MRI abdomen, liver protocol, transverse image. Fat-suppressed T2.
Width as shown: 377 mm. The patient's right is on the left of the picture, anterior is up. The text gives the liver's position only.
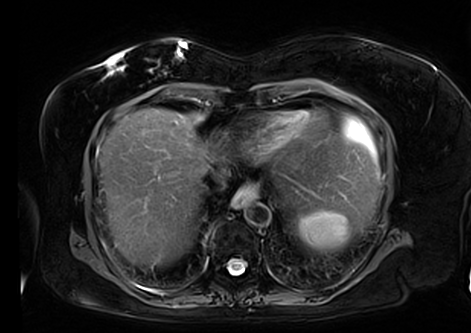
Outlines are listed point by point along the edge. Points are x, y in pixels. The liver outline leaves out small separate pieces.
The liver's border passes through 146,110 166,110 186,116 196,128 207,151 207,168 203,177 200,179 206,187 206,197 204,199 203,209 193,236 186,250 181,255 154,266 148,266 132,260 118,246 114,235 114,229 112,227 111,216 109,214 103,180 98,168 98,156 102,146 115,126 121,121. Another part of it: 330,137 339,137 364,147 378,184 375,206 369,221 352,232 350,220 338,211 318,210 301,217 299,220 290,219 283,211 283,202 281,200 280,190 272,179 272,165 282,154 304,145 314,145 318,142 323,142.